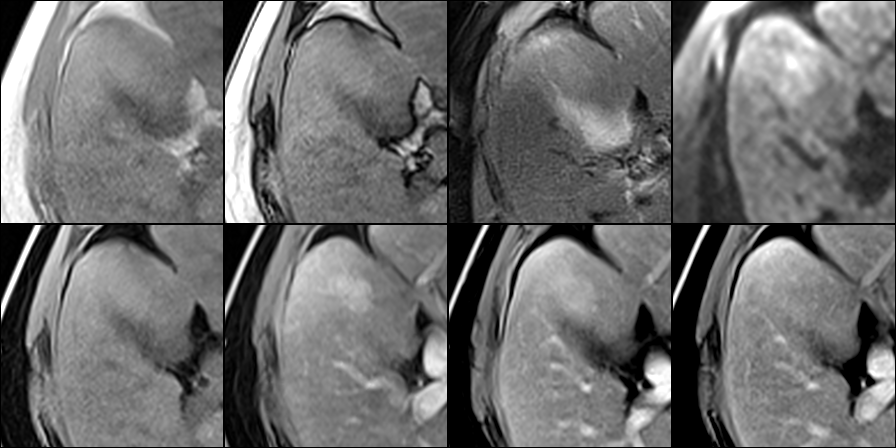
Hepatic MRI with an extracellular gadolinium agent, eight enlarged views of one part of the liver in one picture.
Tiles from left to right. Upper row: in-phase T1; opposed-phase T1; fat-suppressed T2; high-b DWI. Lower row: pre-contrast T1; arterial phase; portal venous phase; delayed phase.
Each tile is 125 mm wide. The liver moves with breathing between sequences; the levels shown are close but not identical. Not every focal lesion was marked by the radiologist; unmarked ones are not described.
- Findings: This image shows a 3.2 cm segment 4 mass. It is mildly hyperintense on T2. It is mildly hyperintense on high b-value diffusion. It is visible on pre-contrast T1. It enhances more than the liver in the arterial phase. It stays brighter than the liver in the portal venous phase (no washout). It is partly darker than the liver in the delayed phase (subtle washout). An enhancing capsule in the delayed phase was recorded for this lesion.
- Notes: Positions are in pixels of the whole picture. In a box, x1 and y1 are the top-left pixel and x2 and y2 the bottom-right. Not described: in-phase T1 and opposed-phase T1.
- Position: Position of the mass on the portal venous phase tile: x1=560 y1=276 x2=595 y2=314. Position of the mass on the pre-contrast T1 tile: x1=111 y1=279 x2=147 y2=317.
- Impression: Mass of 3.2 cm in segment 4. LI-RADS LR-5. Diagnosed as hepatocellular carcinoma on imaging.